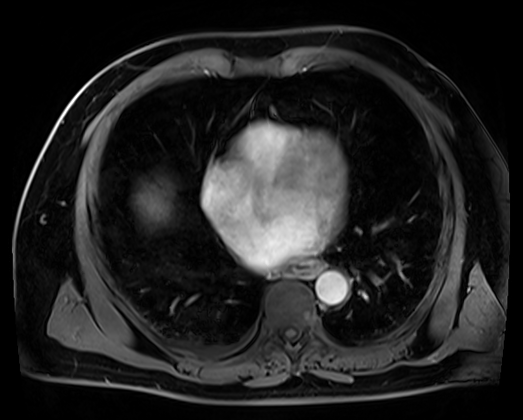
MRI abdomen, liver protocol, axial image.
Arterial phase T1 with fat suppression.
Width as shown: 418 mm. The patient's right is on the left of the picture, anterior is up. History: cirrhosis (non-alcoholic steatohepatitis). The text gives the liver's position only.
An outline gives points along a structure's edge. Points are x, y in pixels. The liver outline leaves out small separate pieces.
The outline of the liver runs through 148,192 159,192 165,194 167,209 166,214 162,218 158,219 150,217 143,210 144,196.